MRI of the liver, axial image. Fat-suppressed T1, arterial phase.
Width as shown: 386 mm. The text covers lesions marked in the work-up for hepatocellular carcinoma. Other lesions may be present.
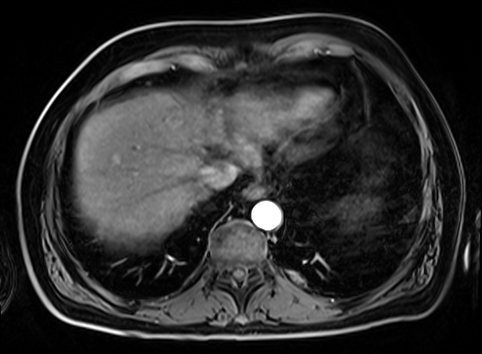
FINDINGS: This image shows an observation of 9 mm in segment 8. It is brighter than the liver in the arterial phase. There is a 1.2 cm observation in segment 4. It enhances slightly more than the liver in the arterial phase.